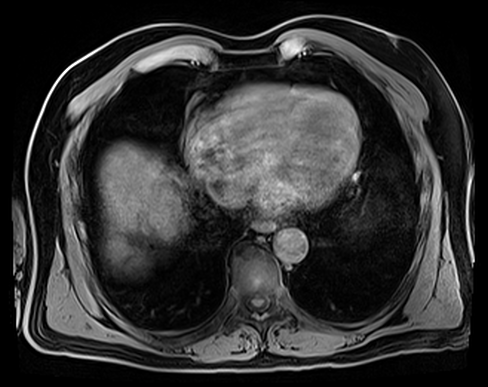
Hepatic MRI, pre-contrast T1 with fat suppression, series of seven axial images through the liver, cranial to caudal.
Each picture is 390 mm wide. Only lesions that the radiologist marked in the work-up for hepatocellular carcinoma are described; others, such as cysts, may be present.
Image 1: A 70 mm lesion in segment 8 has nearly the same signal as the liver on pre-contrast T1.
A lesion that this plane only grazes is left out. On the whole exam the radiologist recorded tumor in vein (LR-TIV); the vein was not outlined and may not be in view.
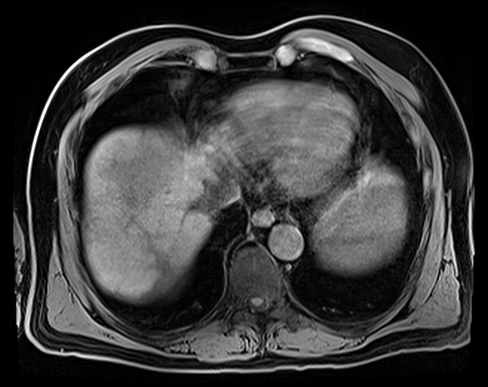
Image 2: The lesion is seen again.
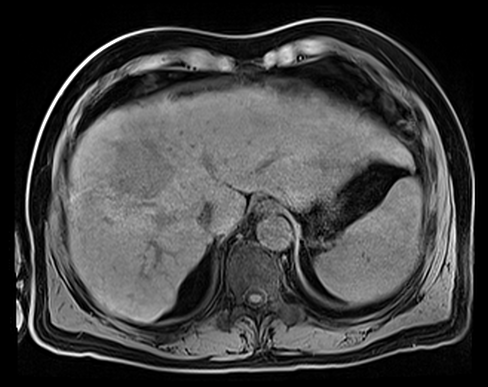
Image 3: The lesion is seen again.
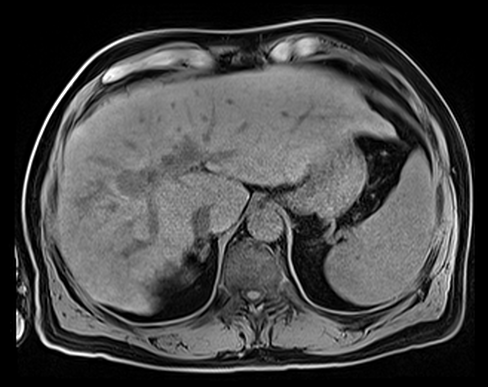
Image 4
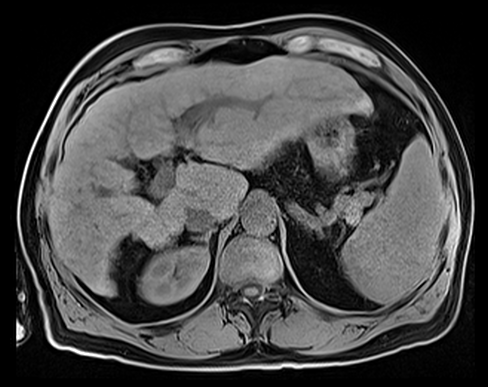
Image 5
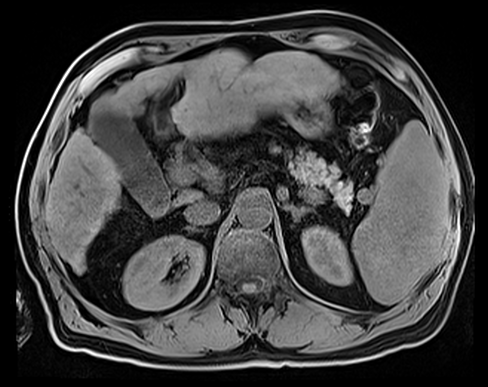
Image 6
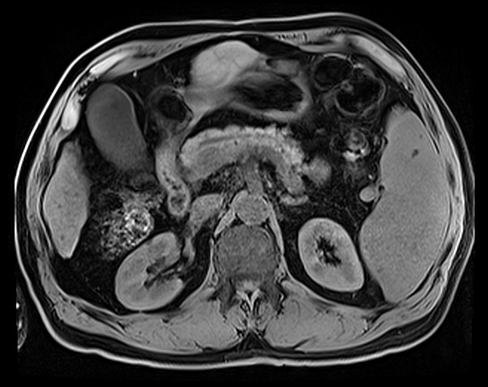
Image 7
Marked on the whole exam (one): 70 mm segment 8 lesion, recorded as HCC. Recorded pattern: infiltrative tumor; Barcelona criteria: beyond early stage. The liver is cirrhotic. The radiologist recorded moderate cirrhotic distortion.